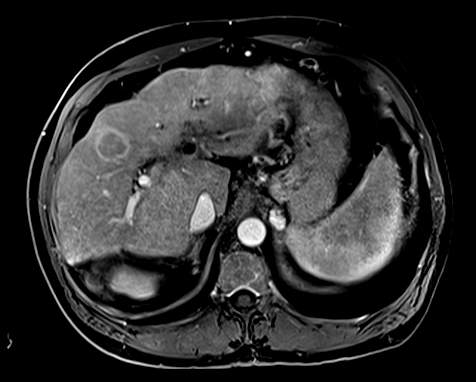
MRI of the liver, axial slice.
Fat-suppressed T1, portal venous phase.
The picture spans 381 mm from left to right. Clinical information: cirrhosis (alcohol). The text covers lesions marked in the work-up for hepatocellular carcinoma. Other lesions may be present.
There is a nodule of 2.8 cm in segment VIII. It is about isointense to the liver in the portal venous phase and has an enhancing capsule.
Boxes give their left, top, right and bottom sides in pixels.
Position of the nodule: left=96, top=129, right=129, bottom=160. A second reader placed it within left=95, top=129, right=128, bottom=160.